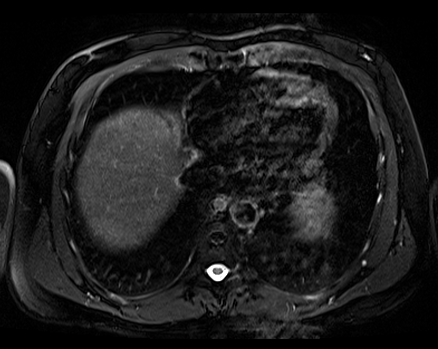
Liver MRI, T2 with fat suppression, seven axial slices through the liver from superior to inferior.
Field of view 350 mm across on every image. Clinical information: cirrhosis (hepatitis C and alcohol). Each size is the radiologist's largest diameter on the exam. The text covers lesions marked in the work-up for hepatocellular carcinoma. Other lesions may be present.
Image 1 of 7
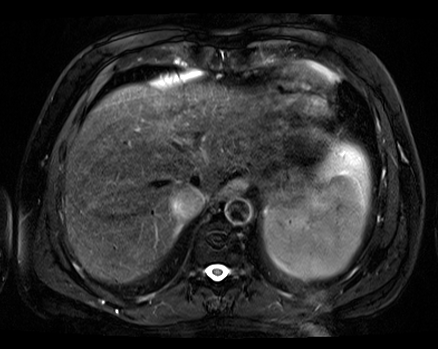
Image 2 of 7: A 32 mm lesion in segment VII has high signal on T2.
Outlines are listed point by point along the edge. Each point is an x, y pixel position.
Outline of the lesion: (185, 186) (194, 186) (200, 192) (204, 201) (204, 204) (197, 216) (193, 219) (190, 219) (187, 223) (179, 221) (168, 207) (172, 193) (178, 188).
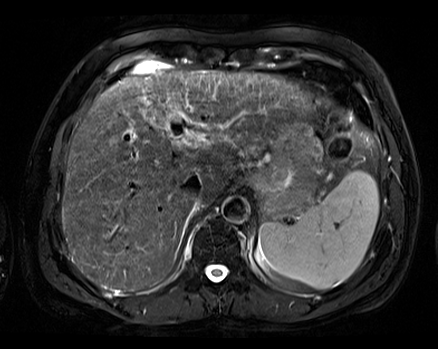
Image 3 of 7
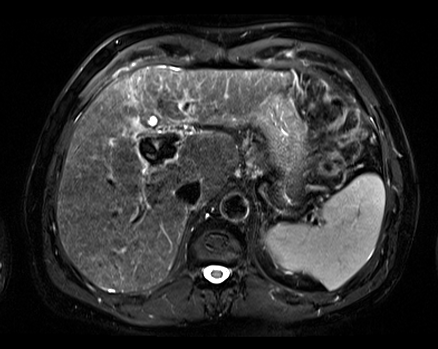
Image 4 of 7
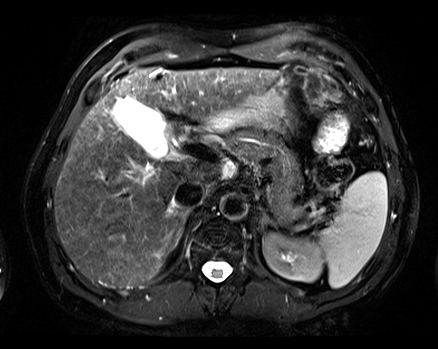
Image 5 of 7
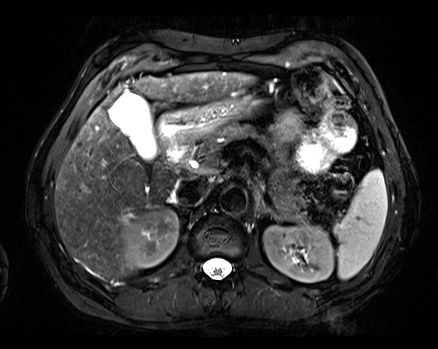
Image 6 of 7
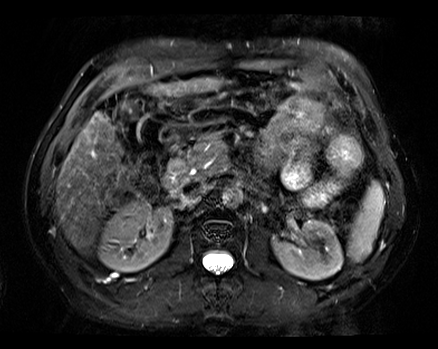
Image 7 of 7
- Impression: One lesion marked on this exam: lesion of 32 mm in segment VII, LR-5, biopsy-proven HCC. Single tumor, early stage by the Barcelona criteria. Background liver as recorded for the exam: moderate cirrhotic distortion.